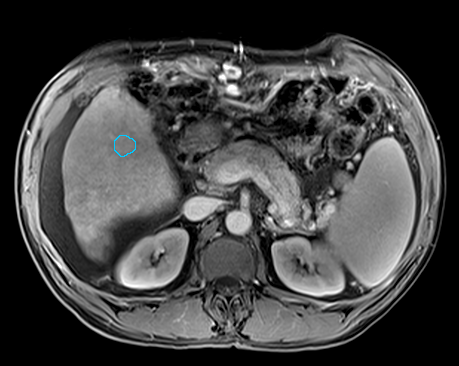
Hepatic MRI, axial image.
T1 fat-sat after contrast, portal venous phase.
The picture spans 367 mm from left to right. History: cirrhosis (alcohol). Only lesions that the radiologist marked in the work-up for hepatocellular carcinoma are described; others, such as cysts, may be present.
Description: An observation of 18 mm in segment 5 is seen. It is about isointense to the liver in the portal venous phase. The radiologist also recorded an enhancing capsule in the portal venous phase. Washout in the portal venous phase was recorded for this lesion and is subtle at most on this image.
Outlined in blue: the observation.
Summary: With all sequences, the radiologist's category is LI-RADS category LR-5 (definitely HCC). HCC by imaging criteria.